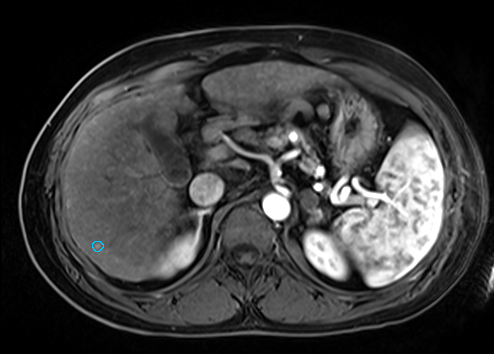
Hepatic MRI, transverse image.
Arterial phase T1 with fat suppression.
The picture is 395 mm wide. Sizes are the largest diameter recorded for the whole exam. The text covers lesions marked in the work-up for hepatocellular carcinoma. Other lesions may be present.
Description: Observation of 6 mm in segment VI. It enhances more than the liver in the arterial phase.
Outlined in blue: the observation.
Summary: With all sequences, the radiologist's category is LR-4, probably HCC. The radiologist's working diagnosis was a dysplastic nodule.